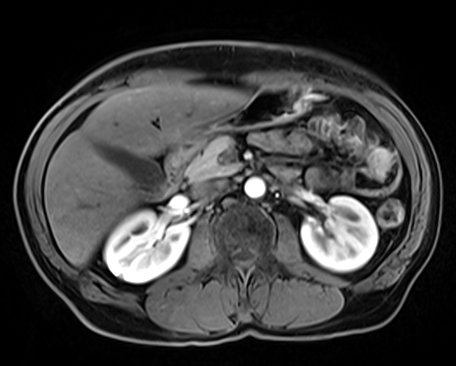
Liver MRI, transverse image.
T1 fat-sat after contrast, arterial phase.
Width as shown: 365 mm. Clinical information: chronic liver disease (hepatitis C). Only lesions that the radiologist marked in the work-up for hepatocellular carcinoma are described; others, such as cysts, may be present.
Conclusion: No HCC was found on this exam.
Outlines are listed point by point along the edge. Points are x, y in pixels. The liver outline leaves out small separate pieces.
The outline of the liver runs through (154, 85) (200, 87) (233, 94) (253, 94) (253, 96) (242, 106) (220, 117) (203, 122) (181, 139) (176, 140) (157, 152) (136, 152) (108, 140) (91, 137) (90, 143) (96, 156) (129, 181) (138, 192) (139, 197) (134, 204) (116, 215) (104, 228) (97, 247) (89, 262) (83, 265) (74, 264) (60, 249) (51, 227) (51, 219) (47, 204) (49, 173) (58, 149) (67, 136) (85, 127) (96, 113) (107, 103) (133, 90).